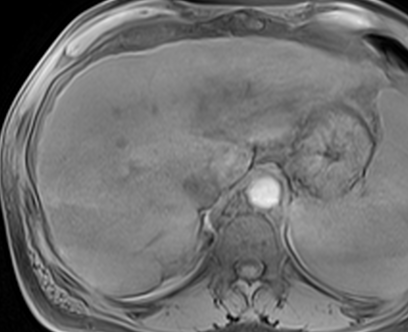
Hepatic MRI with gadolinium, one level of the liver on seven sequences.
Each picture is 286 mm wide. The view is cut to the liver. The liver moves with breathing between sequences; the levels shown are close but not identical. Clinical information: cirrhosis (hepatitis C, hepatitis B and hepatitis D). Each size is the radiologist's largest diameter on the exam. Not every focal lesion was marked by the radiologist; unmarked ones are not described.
(1/7) Unenhanced T1 fat-sat. The 1.3 cm lesion in segment VII has no correlate on pre-contrast T1.
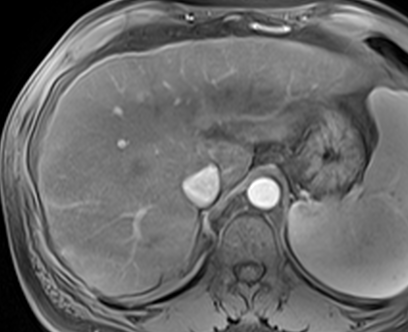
(2/7) Fat-suppressed T1, arterial phase. The lesion in segment VII is hyperenhancing in the arterial phase.
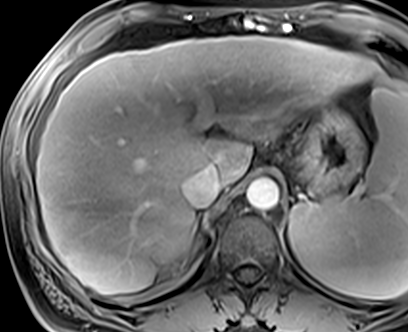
(3/7) Fat-suppressed T1, portal venous phase. The lesion in segment VII is about isointense to the liver in the portal venous phase and has an enhancing capsule.
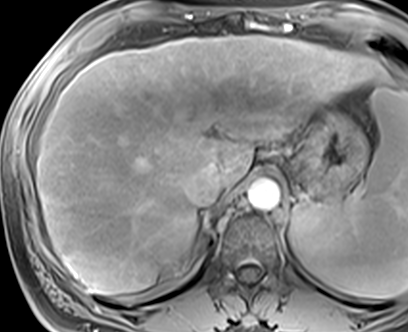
(4/7) T1 fat-sat after contrast, delayed phase. The lesion in segment VII is about isointense to the liver in the delayed phase and has an enhancing capsule.
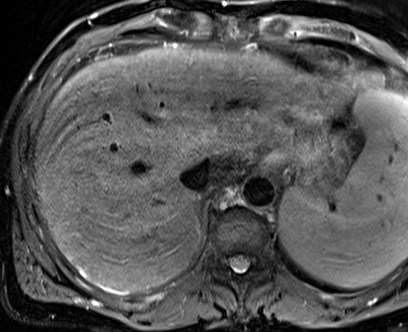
(5/7) Fat-suppressed T2. The lesion in segment VII cannot be told from the liver on T2.
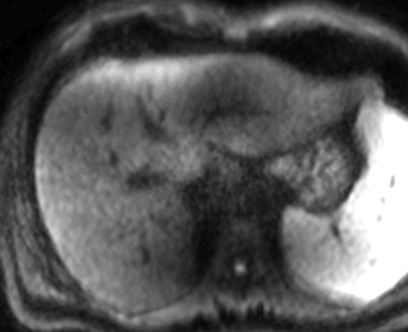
(6/7) DWI at high b-value (b = 600 s/mm²). The lesion in segment VII is not visible on high b-value diffusion.
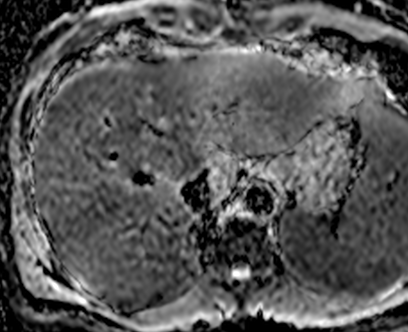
(7/7) Apparent diffusion coefficient map. The lesion in segment VII has no correlate on the ADC map.
The radiologist also recorded washout, which is at most subtle on these images. No restricted diffusion is seen. LI-RADS LR-5. Diagnosed as hepatocellular carcinoma on imaging. Also in view: a 1.2 cm lesion in segment IV (LR-5, HCC by imaging).